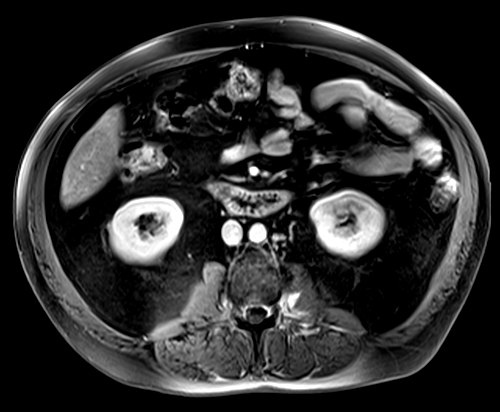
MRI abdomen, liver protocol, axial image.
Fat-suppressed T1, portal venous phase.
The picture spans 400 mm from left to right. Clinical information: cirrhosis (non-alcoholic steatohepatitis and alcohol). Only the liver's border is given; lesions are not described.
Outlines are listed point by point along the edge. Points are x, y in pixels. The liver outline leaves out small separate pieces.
Liver outline: 115,111 117,112 117,121 119,124 119,152 117,155 117,162 111,171 108,180 101,187 86,196 69,203 63,190 68,155 76,141 93,124.